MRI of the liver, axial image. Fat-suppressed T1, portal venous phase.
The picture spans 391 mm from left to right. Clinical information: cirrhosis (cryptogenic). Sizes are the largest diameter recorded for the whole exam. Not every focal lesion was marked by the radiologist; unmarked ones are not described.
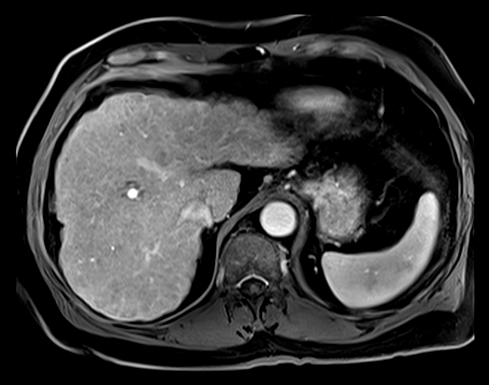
Reading: This image shows a 31 mm lesion in segment 4. It washes out in the portal venous phase. This slice passes off its center. The radiologist also recorded an enhancing capsule in the portal venous phase.
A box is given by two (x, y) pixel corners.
Bounding box of the lesion: (152, 145)-(175, 166).
Conclusion: On the whole exam it was read as LI-RADS category LR-5 (definitely HCC). Diagnosed as hepatocellular carcinoma on imaging.